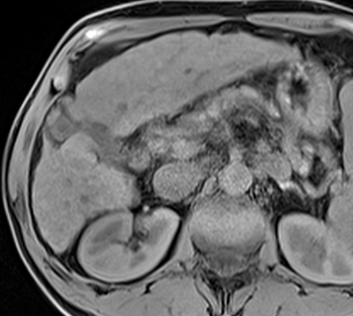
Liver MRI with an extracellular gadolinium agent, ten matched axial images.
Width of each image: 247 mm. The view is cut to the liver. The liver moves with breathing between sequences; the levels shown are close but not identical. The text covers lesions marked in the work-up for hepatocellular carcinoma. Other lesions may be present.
(1/10) Fat-suppressed T1 before contrast. A lesion of 29 mm in segment V is about isointense to the liver on pre-contrast T1.
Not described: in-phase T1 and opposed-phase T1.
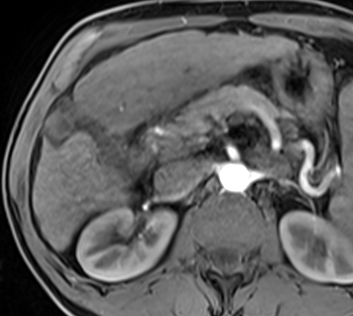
(2/10) Arterial phase, first of three in one breath-hold.
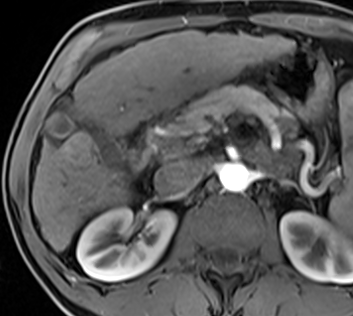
(3/10) Arterial phase, second of three in one breath-hold.
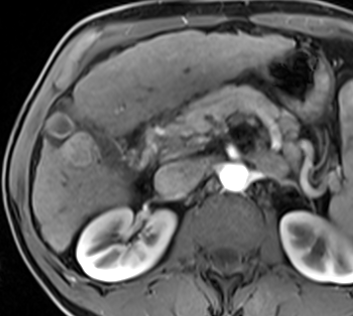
(4/10) Arterial phase, third of three in one breath-hold. The lesion is hyperenhancing in the arterial phase.
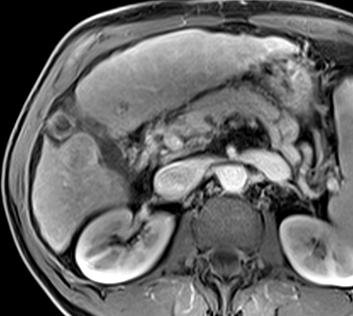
(5/10) T1 fat-sat after contrast, portal venous phase. The lesion shows subtle washout in the portal venous phase and has an enhancing capsule.
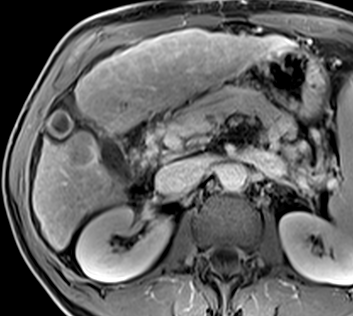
(6/10) Fat-suppressed T1, delayed phase. The lesion washes out in the delayed phase.
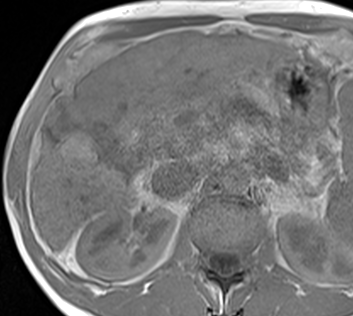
(7/10) In-phase T1.
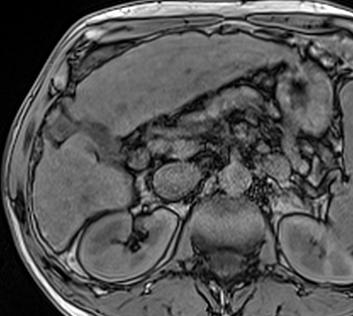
(8/10) Opposed-phase T1.
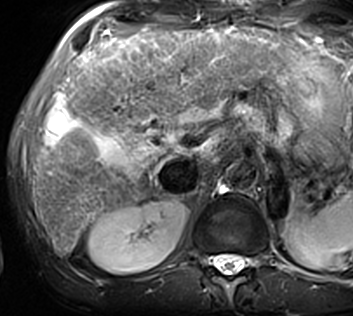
(9/10) T2 fat-sat. The lesion is mildly hyperintense on T2.
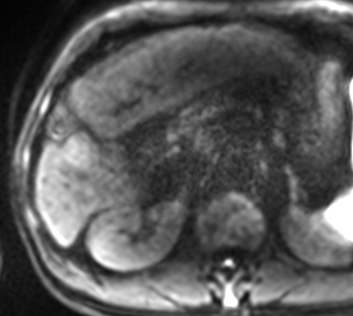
(10/10) DWI at high b-value, b800. The lesion is hyperintense on high b-value diffusion.
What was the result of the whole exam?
29 mm lesion in segment V. Major features: arterial phase hyperenhancement, washout and an enhancing capsule. LR-5, definitely HCC. Tissue diagnosis: well differentiated HCC.